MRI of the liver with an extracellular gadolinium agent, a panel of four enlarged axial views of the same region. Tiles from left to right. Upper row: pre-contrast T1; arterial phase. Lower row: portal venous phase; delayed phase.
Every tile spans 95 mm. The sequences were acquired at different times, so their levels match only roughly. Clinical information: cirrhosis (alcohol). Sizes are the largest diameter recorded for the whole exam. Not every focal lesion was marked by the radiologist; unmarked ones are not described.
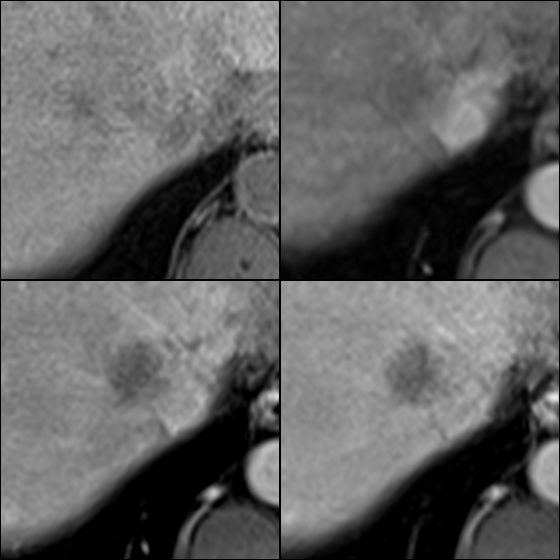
Findings: There is a 28 mm lesion in segment 8. It is about isointense to the liver on pre-contrast T1. It is darker than the liver in the arterial phase. It is darker than the liver in the portal venous phase. It is darker than the liver in the delayed phase. An enhancing capsule was recorded for this lesion. Arterial phase hyperenhancement was recorded for this lesion but is not obvious on these views.
Summary: 28 mm segment 8 lesion. Further features on the exam: necrosis. LI-RADS LR-5. Biopsy showed hepatocellular carcinoma.